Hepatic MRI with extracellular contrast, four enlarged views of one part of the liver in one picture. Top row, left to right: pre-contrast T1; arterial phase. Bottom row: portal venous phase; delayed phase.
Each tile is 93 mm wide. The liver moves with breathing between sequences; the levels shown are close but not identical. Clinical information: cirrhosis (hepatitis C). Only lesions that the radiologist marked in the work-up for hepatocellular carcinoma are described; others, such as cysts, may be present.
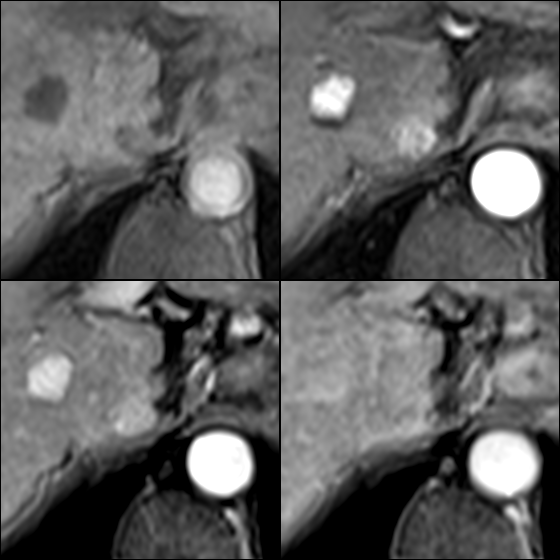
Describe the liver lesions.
This image shows a nodule of 1.7 cm in segment I. It is visible on pre-contrast T1. It shows arterial phase hyperenhancement. It remains hyperintense to the liver in the portal venous phase without washout. It has nearly the same signal as the liver in the delayed phase. The radiologist also recorded an enhancing capsule in the delayed phase. Washout in the delayed phase was recorded for this lesion and is subtle at most on these views.
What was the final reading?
1.7 cm segment I nodule. LR-5 (definitely HCC). HCC by imaging criteria.